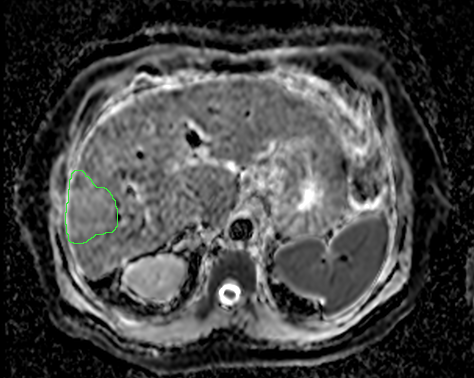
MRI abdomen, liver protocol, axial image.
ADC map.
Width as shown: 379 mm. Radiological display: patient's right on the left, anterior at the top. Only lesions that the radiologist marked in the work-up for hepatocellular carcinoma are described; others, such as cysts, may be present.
Findings: There is a mass of 63 mm in segments 5, 6, 7 and 8. It can be seen on the ADC map.
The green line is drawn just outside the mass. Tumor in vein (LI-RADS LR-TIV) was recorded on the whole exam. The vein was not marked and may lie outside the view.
IMPRESSION: Tissue diagnosis: HCC.